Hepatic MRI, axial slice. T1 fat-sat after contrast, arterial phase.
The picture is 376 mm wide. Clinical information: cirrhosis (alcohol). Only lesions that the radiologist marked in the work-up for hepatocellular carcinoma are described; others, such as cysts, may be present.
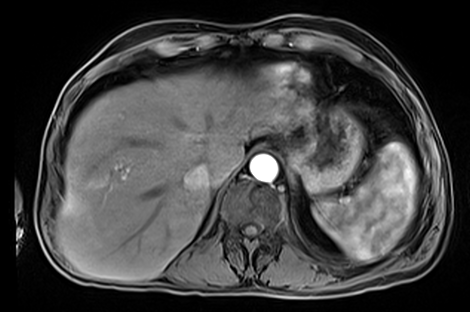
Summary: This patient had no HCC.